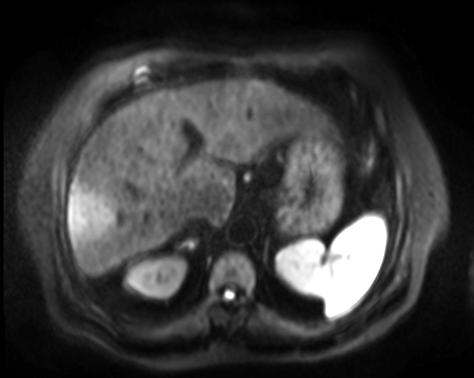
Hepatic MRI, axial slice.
Diffusion-weighted, high b-value (b = 600 s/mm²).
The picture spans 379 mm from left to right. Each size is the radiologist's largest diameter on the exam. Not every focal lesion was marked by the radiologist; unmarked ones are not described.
- Findings: A 63 mm observation in segments V, VI, VII and VIII is seen. It has high signal on high b-value diffusion.
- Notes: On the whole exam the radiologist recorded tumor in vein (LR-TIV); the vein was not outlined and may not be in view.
- Impression: Biopsy showed hepatocellular carcinoma.